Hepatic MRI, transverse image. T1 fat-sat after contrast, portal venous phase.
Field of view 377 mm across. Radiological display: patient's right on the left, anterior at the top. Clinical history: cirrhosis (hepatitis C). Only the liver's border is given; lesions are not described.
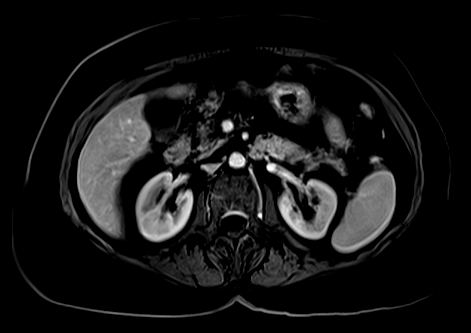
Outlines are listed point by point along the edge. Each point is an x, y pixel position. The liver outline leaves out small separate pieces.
Liver outline: 190,84 190,92 188,95 181,98 173,99 166,96 154,96 146,99 141,104 141,114 150,126 153,135 151,137 151,143 144,156 132,165 120,178 119,199 120,209 122,211 122,234 120,237 115,237 93,219 84,199 83,190 81,188 81,163 83,161 84,151 87,144 100,125 117,109 131,100 147,93 159,92 175,86 188,86.